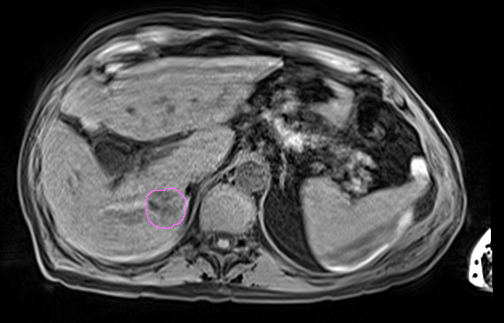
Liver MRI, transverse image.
Unenhanced T1 fat-sat.
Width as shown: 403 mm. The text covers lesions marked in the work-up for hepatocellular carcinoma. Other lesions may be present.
{"findings": "A 3.5 cm lesion in segment 7 is seen. It is darker than the liver on pre-contrast T1.",
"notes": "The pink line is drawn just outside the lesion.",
"impression": "Reading of the full exam: LI-RADS category LR-5 (definitely HCC). Biopsy: well differentiated hepatocellular carcinoma."}